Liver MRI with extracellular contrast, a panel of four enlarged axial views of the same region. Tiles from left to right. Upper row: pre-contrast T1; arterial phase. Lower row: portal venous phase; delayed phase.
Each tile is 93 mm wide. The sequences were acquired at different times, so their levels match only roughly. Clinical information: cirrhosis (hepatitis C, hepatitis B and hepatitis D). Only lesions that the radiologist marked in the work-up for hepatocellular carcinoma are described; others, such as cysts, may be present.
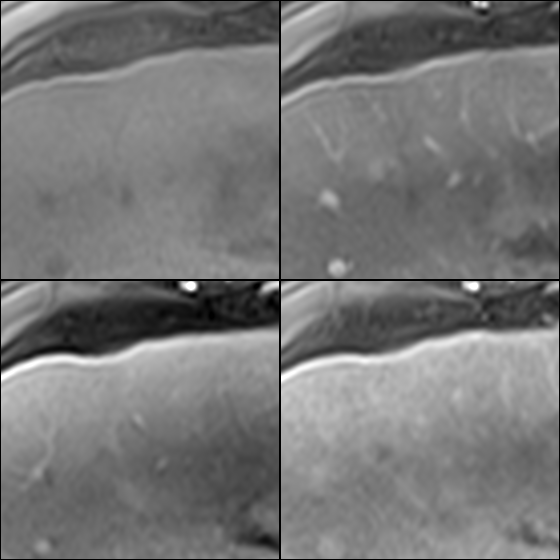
This image shows a lesion of 1.2 cm in segment 4. It is brighter than the liver in the arterial phase. It is partly darker than the liver in the portal venous phase (subtle washout). It shows washout in the delayed phase. It cannot be told from the liver on pre-contrast T1. The radiologist also recorded an enhancing capsule. Major features: arterial phase hyperenhancement, washout and an enhancing capsule. LR-5 (definitely HCC). HCC by imaging criteria.